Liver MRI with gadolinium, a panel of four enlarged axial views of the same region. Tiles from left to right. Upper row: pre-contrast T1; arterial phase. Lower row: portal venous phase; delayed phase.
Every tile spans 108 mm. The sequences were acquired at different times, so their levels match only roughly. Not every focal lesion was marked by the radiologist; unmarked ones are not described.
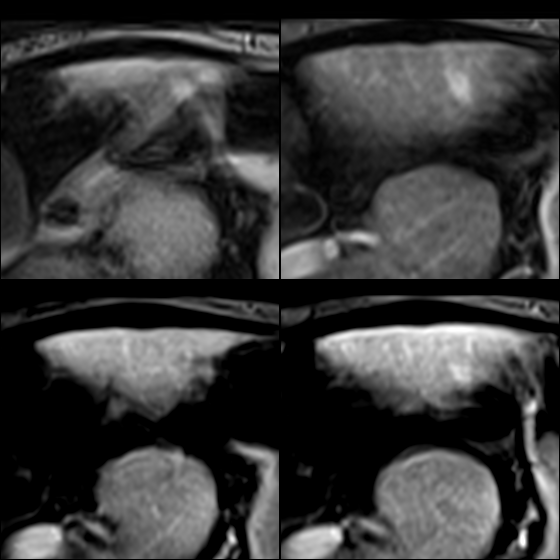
FINDINGS: There is a lesion of 12 mm in segment 3. It can be seen on pre-contrast T1. It is hyperenhancing in the arterial phase. It shows washout in the portal venous phase and has no enhancing capsule. It has nearly the same signal as the liver in the delayed phase.
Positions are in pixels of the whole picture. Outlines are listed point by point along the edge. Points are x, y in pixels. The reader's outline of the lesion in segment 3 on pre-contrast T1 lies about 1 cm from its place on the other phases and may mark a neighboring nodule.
Outline of the lesion on the delayed phase tile: (454, 350) (466, 357) (470, 368) (469, 382) (458, 382) (454, 378) (450, 364). On the pre-contrast T1 tile, the outline of the lesion runs through (175, 79) (182, 79) (190, 87) (190, 94) (186, 98) (174, 93).
Conclusion: 12 mm segment 3 lesion. Major features: arterial phase hyperenhancement and washout. LR-5, definitely HCC. HCC by imaging criteria.